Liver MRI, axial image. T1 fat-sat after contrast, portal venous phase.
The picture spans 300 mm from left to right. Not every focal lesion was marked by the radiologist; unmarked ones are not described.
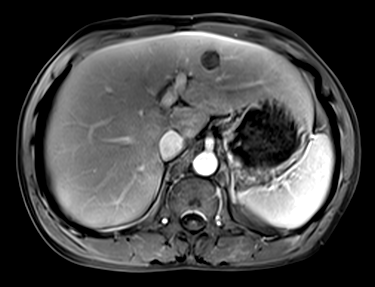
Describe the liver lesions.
There is an observation of 18 mm in segment 2. It washes out in the portal venous phase. An enhancing capsule in the portal venous phase was recorded for this lesion.
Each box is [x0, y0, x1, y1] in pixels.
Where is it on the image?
The observation lies within [200, 50, 220, 71].